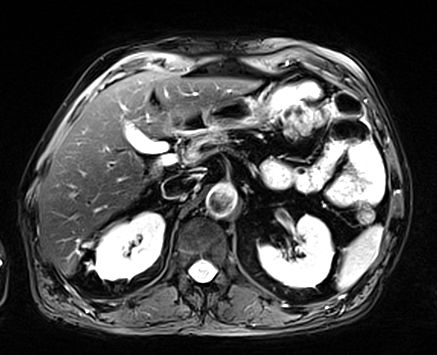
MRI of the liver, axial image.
Fat-suppressed T2.
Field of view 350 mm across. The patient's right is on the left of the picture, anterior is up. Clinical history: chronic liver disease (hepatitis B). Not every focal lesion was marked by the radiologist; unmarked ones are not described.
- Impression: No HCC was found on this exam.
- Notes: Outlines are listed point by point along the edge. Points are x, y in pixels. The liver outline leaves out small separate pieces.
The outline of the liver runs through 138,72 153,72 162,77 176,78 179,80 260,83 243,93 236,94 226,99 214,100 212,102 196,106 173,117 163,127 161,134 158,135 150,135 129,116 125,116 121,120 120,134 129,150 135,155 141,164 140,180 132,195 108,216 101,219 82,238 79,245 79,258 71,274 57,262 57,259 46,240 45,231 42,227 42,190 48,177 54,170 68,139 86,112 89,111 92,104 101,96 101,94 112,86.